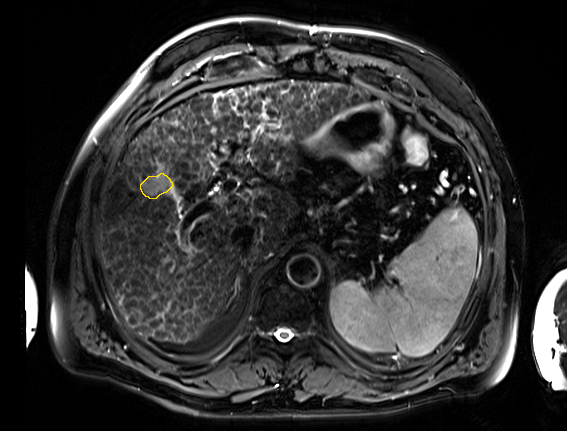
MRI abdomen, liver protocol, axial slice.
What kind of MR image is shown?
T2 fat-sat.
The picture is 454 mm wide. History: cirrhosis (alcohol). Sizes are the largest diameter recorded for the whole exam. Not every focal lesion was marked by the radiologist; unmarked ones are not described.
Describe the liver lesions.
A lesion of 4.8 cm in segment V is seen. It is mildly hyperintense on T2. This slice passes off its center.
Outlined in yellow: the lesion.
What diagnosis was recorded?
On the whole exam it was read as LI-RADS LR-5. Tissue diagnosis: well differentiated HCC.